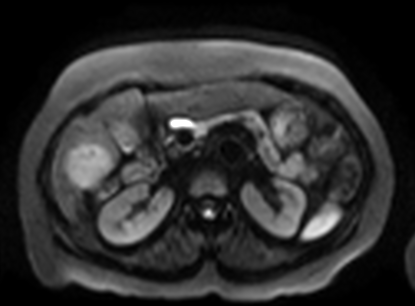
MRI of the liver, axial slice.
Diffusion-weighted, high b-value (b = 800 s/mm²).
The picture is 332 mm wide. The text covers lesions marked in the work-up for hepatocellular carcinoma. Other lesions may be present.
There is a lesion of 4.7 cm in segment V. It is brighter than the liver on high b-value diffusion.
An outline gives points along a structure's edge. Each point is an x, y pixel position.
The outline of the lesion runs through 80,151 106,151 108,159 114,165 111,175 107,176 104,182 93,193 87,193 73,186 69,178 69,162 72,156.